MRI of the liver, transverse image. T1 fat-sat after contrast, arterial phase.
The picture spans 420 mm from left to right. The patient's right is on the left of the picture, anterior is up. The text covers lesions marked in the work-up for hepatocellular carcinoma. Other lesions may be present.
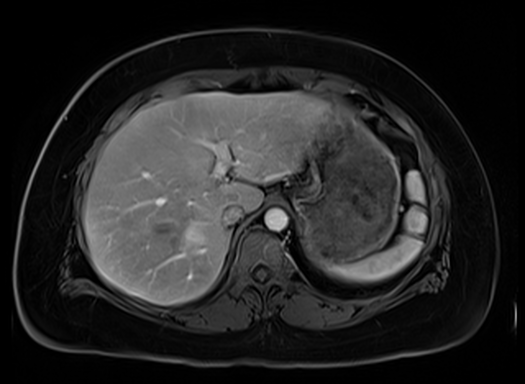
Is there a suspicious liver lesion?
2.1 cm observation in segment 7. It is hyperenhancing in the arterial phase. It is cut away from its widest part here.
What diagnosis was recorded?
Reading of the full exam: LI-RADS category LR-5 (definitely HCC). Biopsy: well differentiated hepatocellular carcinoma.